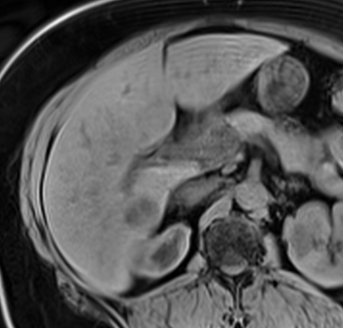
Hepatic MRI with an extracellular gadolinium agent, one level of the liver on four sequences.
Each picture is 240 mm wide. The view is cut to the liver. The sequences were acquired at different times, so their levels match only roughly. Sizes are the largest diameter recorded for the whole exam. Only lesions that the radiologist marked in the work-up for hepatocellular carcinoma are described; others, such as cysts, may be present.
Image 1 of 4: Pre-contrast T1 with fat suppression. A 3.0 cm lesion in segment 7 has low signal on pre-contrast T1.
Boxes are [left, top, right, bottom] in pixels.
Position of the lesion: [127, 200, 161, 234].
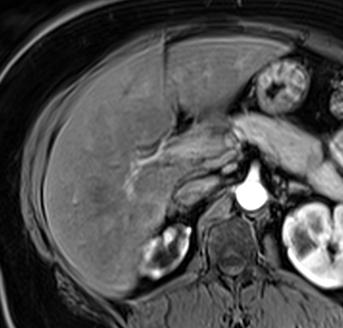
Image 2 of 4: Arterial phase T1 with fat suppression. The lesion shows arterial phase hyperenhancement. The lesion lies within [139, 193, 165, 228].
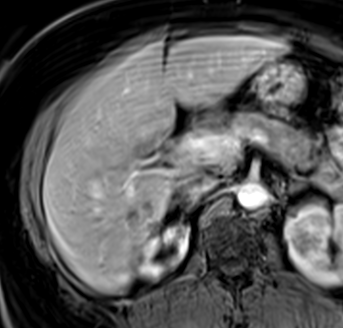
Image 3 of 4: T1 fat-sat after contrast, portal venous phase. The lesion washes out in the portal venous phase. Bounding box of the lesion: [125, 197, 161, 234].
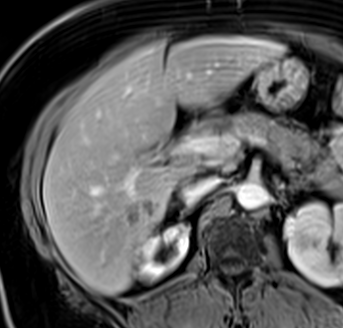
Image 4 of 4: T1 fat-sat after contrast, delayed phase. The lesion is darker than the liver in the delayed phase (washout). Position of the lesion: [127, 199, 159, 226].
- Impression: 3.0 cm lesion in segment 7. Major features: arterial phase hyperenhancement and washout. Also recorded: fat in the lesion. LI-RADS LR-5. Tissue diagnosis: well differentiated HCC.